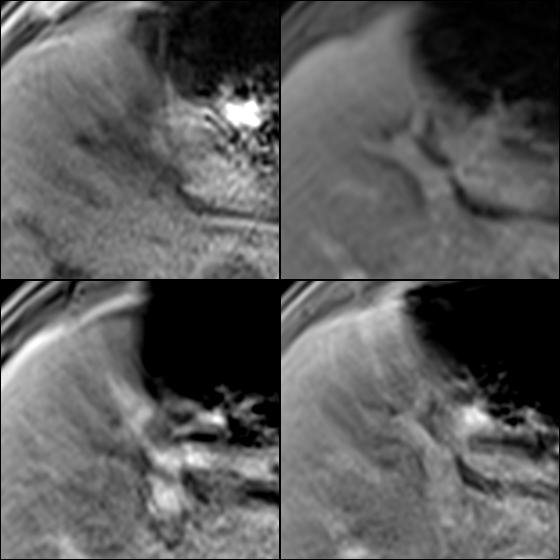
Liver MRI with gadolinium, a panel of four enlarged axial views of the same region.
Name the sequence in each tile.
Tiles from left to right. Upper row: pre-contrast T1; early post-contrast T1. Lower row: portal venous phase; delayed phase.
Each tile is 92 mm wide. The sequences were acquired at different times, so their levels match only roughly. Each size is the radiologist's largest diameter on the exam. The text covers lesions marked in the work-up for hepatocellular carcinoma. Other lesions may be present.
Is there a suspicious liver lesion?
This patient had no HCC. No cirrhosis was recorded.